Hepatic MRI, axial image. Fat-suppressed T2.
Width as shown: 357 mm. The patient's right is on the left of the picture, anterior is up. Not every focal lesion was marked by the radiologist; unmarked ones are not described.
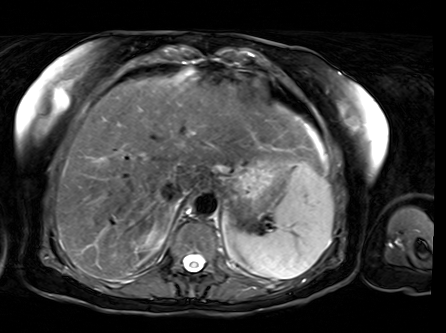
FINDINGS: A 12 mm lesion in segment 8 is seen. It is mildly hyperintense on T2.